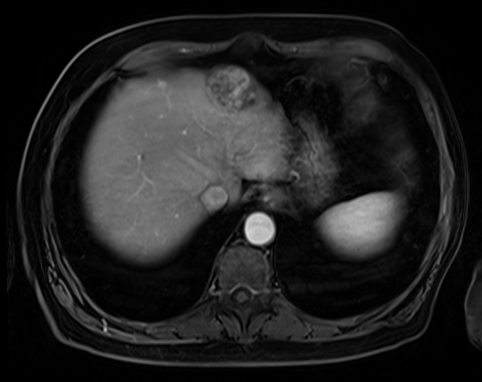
Hepatic MRI, transverse image.
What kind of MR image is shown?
T1 fat-sat after contrast, arterial phase.
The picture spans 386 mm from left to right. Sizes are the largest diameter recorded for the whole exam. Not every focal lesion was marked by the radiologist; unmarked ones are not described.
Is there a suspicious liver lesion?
Observation of 6.2 cm in segments 2 and 3. It is darker than the liver in the arterial phase. The radiologist also recorded arterial phase hyperenhancement, which is hard to see on this image.
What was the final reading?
With all sequences, the radiologist's category is LI-RADS LR-5. Diagnosed as hepatocellular carcinoma on imaging.